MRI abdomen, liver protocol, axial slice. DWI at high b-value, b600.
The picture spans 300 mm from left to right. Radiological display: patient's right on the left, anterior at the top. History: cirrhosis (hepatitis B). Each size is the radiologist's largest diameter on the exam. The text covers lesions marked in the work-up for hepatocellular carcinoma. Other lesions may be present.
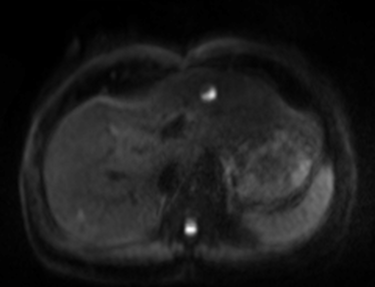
This image shows a lesion of 18 mm in segment 2. It is markedly hyperintense on high b-value diffusion.
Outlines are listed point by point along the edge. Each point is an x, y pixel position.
Outline of the lesion: (203, 85) (216, 86) (216, 96) (210, 101) (204, 101) (200, 97) (200, 88). On the whole exam it was read as LI-RADS category LR-5 (definitely HCC). Diagnosed as hepatocellular carcinoma on imaging.